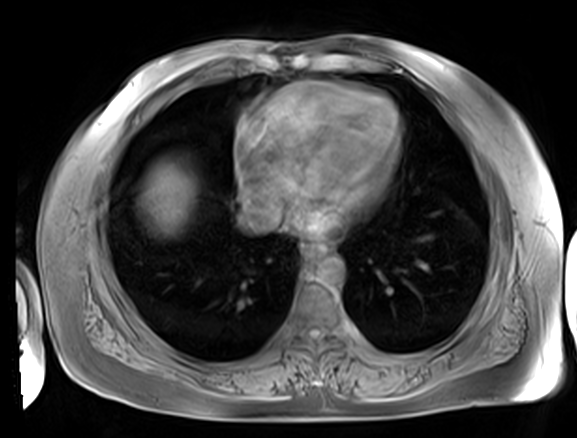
MRI of the liver, pre-contrast T1 with fat suppression, series of seven axial images through the liver, cranial to caudal.
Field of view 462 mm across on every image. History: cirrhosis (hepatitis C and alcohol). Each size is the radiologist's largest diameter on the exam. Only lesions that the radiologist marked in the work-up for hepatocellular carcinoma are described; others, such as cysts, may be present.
Image 1
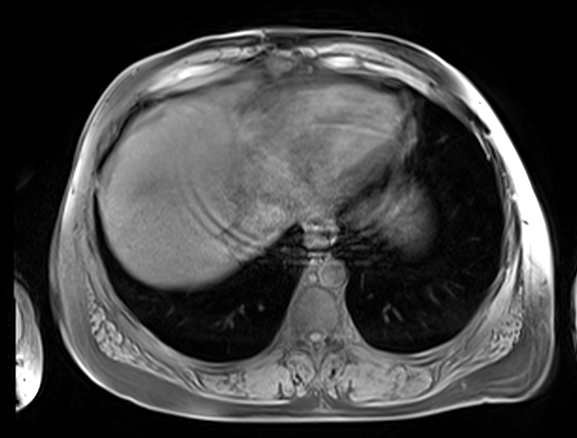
Image 2
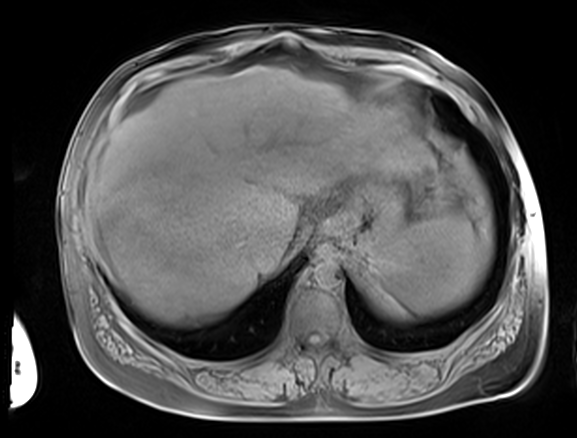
Image 3
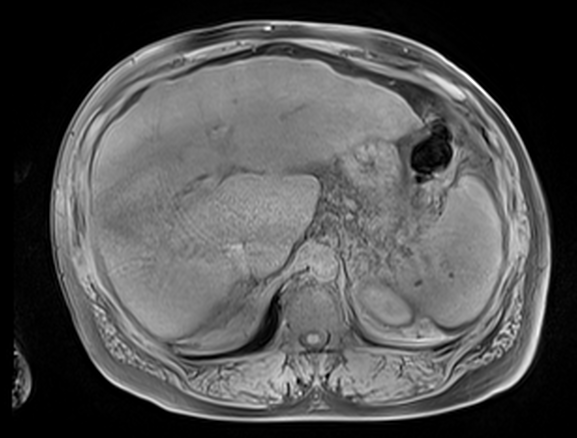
Image 4
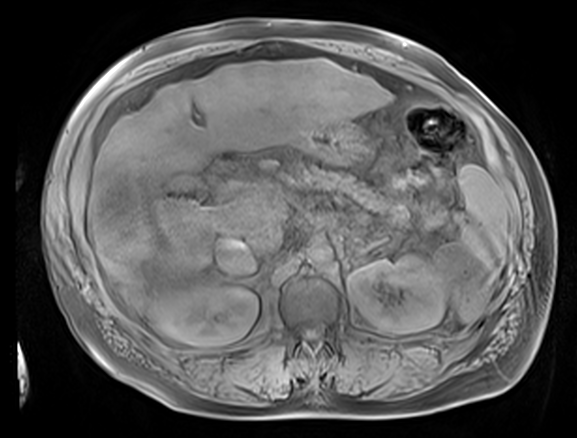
Image 5
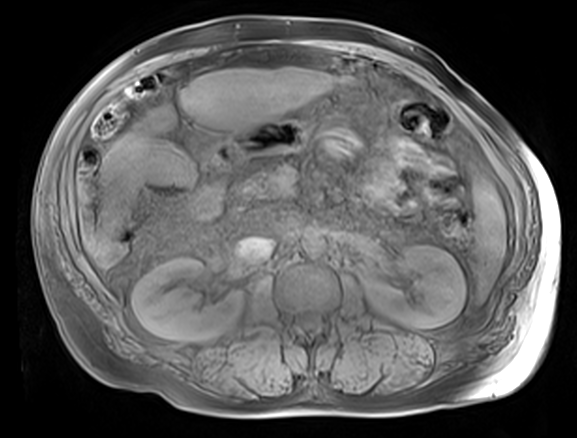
Image 6
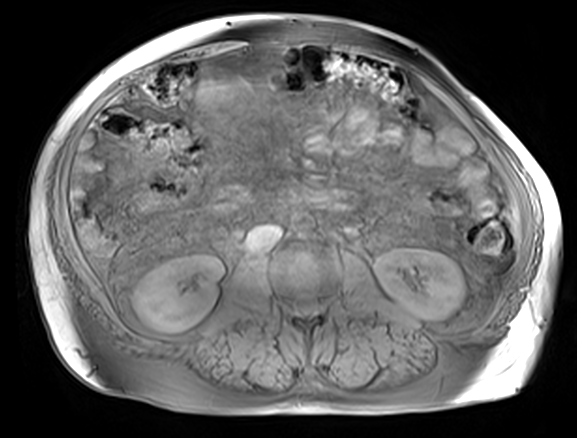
Image 7
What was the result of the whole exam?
No hepatocellular carcinoma was diagnosed in this patient.